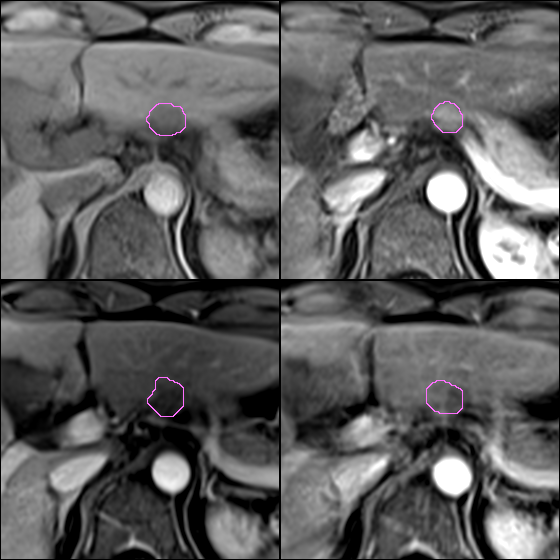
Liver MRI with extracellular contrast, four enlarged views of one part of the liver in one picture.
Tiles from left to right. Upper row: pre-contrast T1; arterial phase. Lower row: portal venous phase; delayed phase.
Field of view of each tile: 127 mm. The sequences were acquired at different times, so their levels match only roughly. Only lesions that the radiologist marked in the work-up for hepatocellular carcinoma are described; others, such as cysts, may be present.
Description: An 18 mm segment III nodule is seen. It has low signal on pre-contrast T1. It shows arterial phase hyperenhancement. It is darker than the liver in the portal venous phase (washout). It is darker than the liver in the delayed phase (washout). An enhancing capsule was recorded for this lesion.
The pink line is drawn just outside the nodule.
Summary: 18 mm segment III nodule. Major LI-RADS features recorded: arterial phase hyperenhancement, washout and an enhancing capsule. LR-5, definitely HCC. Biopsy: moderately differentiated hepatocellular carcinoma.